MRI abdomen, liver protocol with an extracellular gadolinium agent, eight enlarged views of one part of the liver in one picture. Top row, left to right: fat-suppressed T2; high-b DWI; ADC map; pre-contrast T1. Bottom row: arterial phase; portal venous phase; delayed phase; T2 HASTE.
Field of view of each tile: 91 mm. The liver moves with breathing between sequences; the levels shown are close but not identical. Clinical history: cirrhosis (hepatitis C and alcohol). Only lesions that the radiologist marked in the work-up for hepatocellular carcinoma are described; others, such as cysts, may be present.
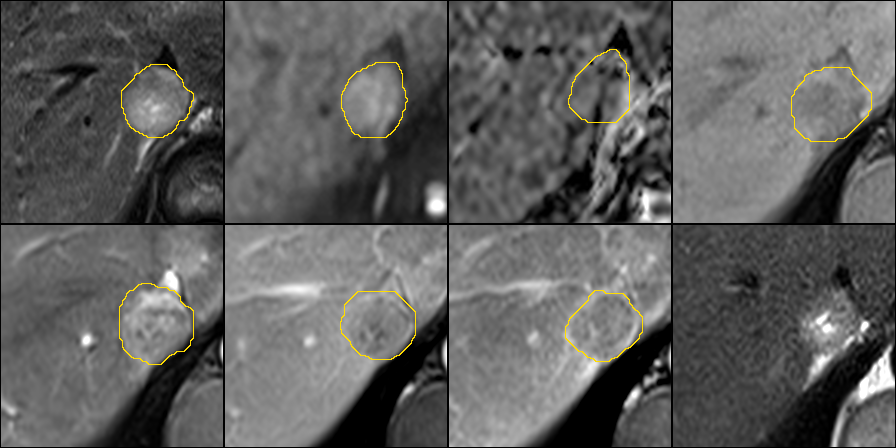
FINDINGS: A 32 mm lesion in segment VII is seen. It has high signal on T2. It is hyperintense on high b-value diffusion. It can be seen on the ADC map. It has low signal on pre-contrast T1. It is hyperenhancing in the arterial phase. It washes out in the portal venous phase. It shows subtle washout in the delayed phase and is bordered by an enhancing capsule.
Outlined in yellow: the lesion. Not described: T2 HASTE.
Impression: Lesion of 32 mm in segment VII. Major features: arterial phase hyperenhancement, washout and an enhancing capsule. LR-5 (definitely HCC). Biopsy: moderately differentiated hepatocellular carcinoma.